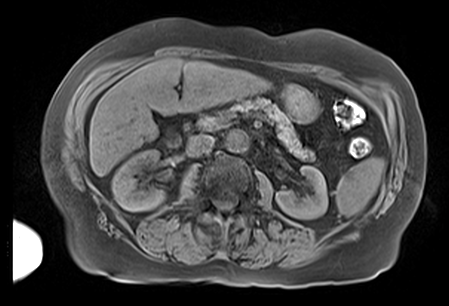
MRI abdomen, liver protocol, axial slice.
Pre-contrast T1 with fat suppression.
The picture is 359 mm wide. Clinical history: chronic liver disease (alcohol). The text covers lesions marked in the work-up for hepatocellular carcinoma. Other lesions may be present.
Findings: This image shows a 1.4 cm nodule in segment 4. It is about isointense to the liver on pre-contrast T1. It is cut away from its widest part here.
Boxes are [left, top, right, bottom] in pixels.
Bounding box of the nodule: [170, 75, 177, 84].